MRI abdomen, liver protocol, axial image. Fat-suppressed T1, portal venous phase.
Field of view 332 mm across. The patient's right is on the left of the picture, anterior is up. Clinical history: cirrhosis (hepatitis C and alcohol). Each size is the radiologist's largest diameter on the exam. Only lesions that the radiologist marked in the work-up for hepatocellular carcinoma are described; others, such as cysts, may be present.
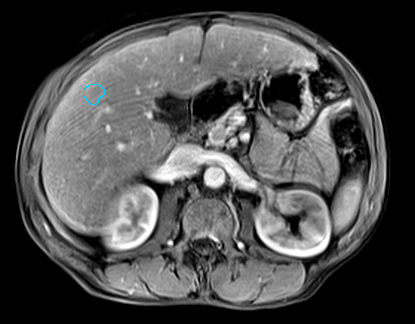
Findings: There is a 22 mm segment V nodule. It is about isointense to the liver in the portal venous phase and has an enhancing capsule. It is cut away from its widest part here. Washout in the portal venous phase was recorded for this lesion and is subtle at most on this image.
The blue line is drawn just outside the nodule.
Summary: With all sequences, the radiologist's category is LR-5 (definitely HCC). Biopsy showed poorly differentiated hepatocellular carcinoma.